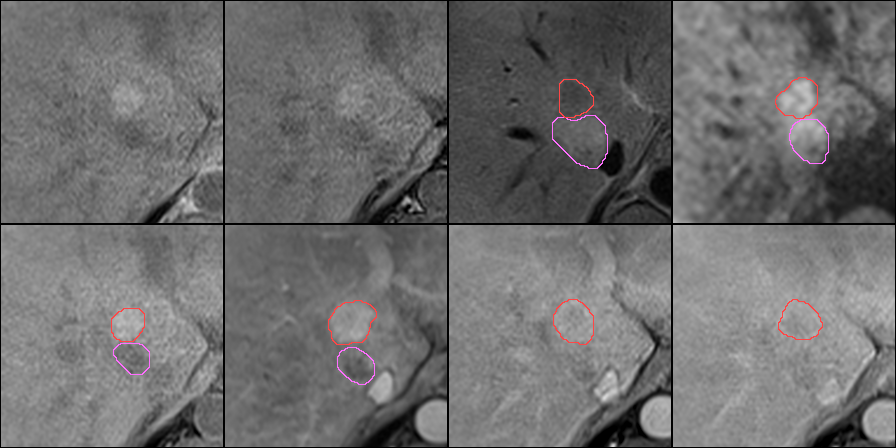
MRI of the liver with gadolinium, eight enlarged views of one part of the liver in one picture.
Top row, left to right: in-phase T1; opposed-phase T1; fat-suppressed T2; high-b DWI. Bottom row: pre-contrast T1; arterial phase; portal venous phase; delayed phase.
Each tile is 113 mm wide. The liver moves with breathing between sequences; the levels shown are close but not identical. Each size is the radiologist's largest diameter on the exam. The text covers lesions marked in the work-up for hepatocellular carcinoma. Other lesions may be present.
Reading: This image shows a 24 mm nodule in segment VIII. It is darker than the liver on T2. It is hyperintense on high b-value diffusion. It is hyperintense on pre-contrast T1. It is brighter than the liver in the arterial phase. It has nearly the same signal as the liver in the portal venous phase and is bordered by an enhancing capsule. It shows subtle washout in the delayed phase.
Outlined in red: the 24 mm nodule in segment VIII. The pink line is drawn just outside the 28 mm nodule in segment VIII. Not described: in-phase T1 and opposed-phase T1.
Impression: Nodule of 24 mm in segment VIII. Major features: arterial phase hyperenhancement, washout and an enhancing capsule. LR-5, definitely HCC. Tissue diagnosis: HCC. Another marked finding is a nodule of 28 mm in segment VIII (LR-5, biopsy-proven HCC).